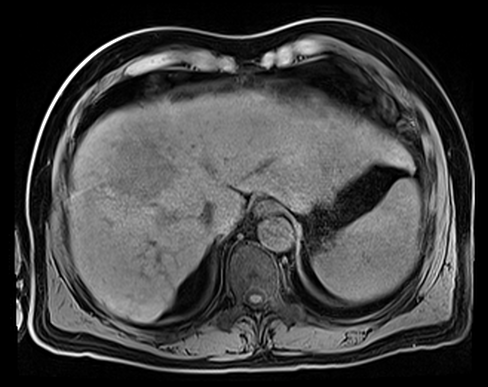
MRI of the liver, axial slice.
Fat-suppressed T1 before contrast.
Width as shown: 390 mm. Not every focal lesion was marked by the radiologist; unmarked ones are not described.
- Findings: This image shows a 70 mm segment VIII observation. It is darker than the liver on pre-contrast T1. This slice passes off its center.
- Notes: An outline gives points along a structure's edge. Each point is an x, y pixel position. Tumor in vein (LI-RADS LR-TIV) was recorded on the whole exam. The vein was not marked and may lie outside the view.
- Position: Outline of the observation: 139,141 149,141 156,153 171,165 172,179 163,189 153,195 138,196 120,189 114,184 110,176 110,170 119,151 127,145.